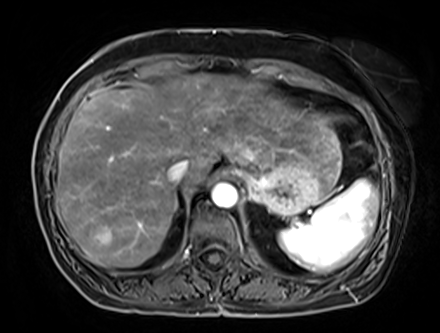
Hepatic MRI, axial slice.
Fat-suppressed T1, arterial phase.
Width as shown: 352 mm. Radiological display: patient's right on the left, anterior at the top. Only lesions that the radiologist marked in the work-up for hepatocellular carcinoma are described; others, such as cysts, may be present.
{"findings": "30 mm segment 7 lesion. It shows arterial phase hyperenhancement. This slice passes off its center.",
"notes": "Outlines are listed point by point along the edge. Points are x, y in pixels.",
"position": "Outline of the lesion: 101,226 106,226 111,234 111,244 109,246 106,246 98,237 98,231.", "impression": "With all sequences, the radiologist's category is LR-5, definitely HCC. Diagnosed as hepatocellular carcinoma on imaging."}